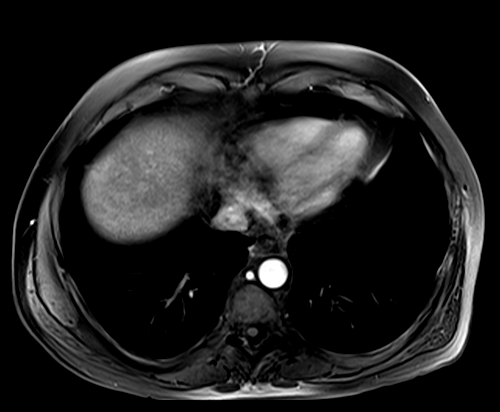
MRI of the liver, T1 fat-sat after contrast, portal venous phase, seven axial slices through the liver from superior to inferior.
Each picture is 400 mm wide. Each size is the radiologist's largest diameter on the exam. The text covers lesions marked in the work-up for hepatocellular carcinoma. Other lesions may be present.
Image 1 of 7
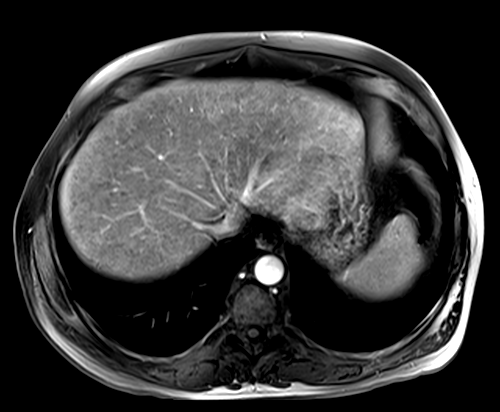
Image 2 of 7: A 28 mm segment II observation washes out in the portal venous phase.
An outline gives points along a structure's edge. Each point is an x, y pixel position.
The outline of the observation in segment II runs through (297, 208) (307, 208) (318, 214) (319, 220) (313, 228) (299, 229) (288, 221) (288, 217).
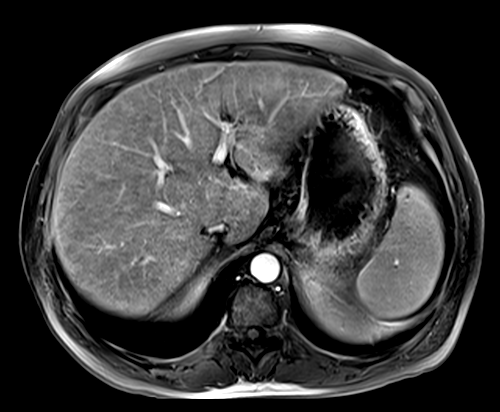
Image 3 of 7
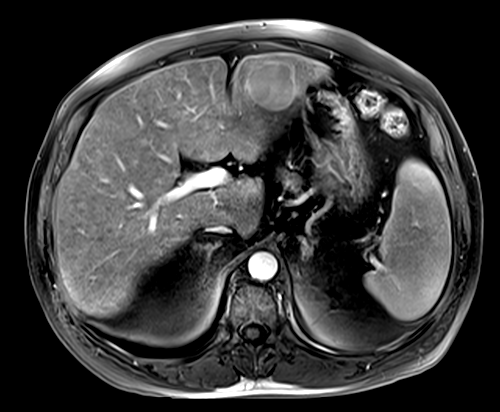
Image 4 of 7: A 42 mm observation in segment III is brighter than the liver in the portal venous phase. Outline of the observation in segment III: (265, 63) (282, 63) (290, 66) (290, 75) (294, 82) (294, 93) (290, 103) (283, 107) (270, 109) (268, 107) (262, 106) (249, 93) (249, 74) (253, 69).
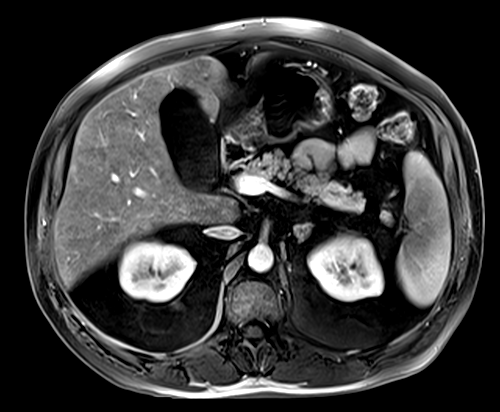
Image 5 of 7
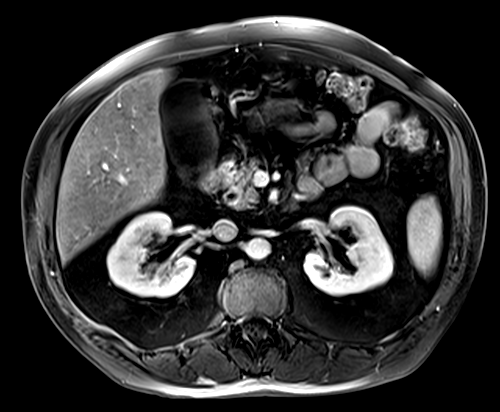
Image 6 of 7
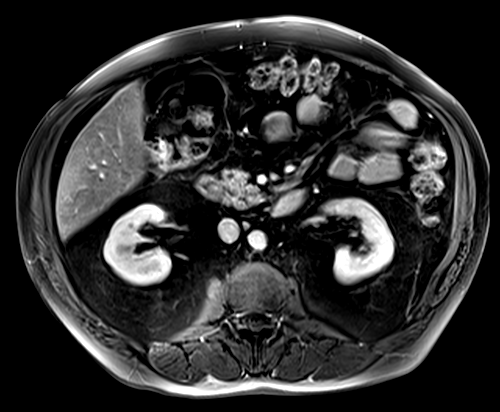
Image 7 of 7
Description: The 17 mm observation in segment VIII has no correlate in the portal venous phase.
Conclusion: Marked on the whole exam (three): 42 mm observation in segment III, LR-5, HCC by imaging; 28 mm segment II observation, LR-5, HCC by imaging; observation of 17 mm in segment VIII, LR-3, presumed dysplastic nodule. Multiple tumors, beyond early stage by the Barcelona criteria. Background: cirrhosis. Background liver as recorded for the exam: mild cirrhotic distortion.